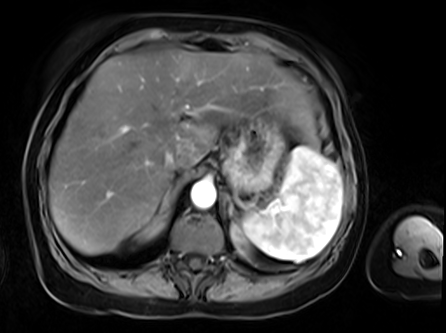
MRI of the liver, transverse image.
T1 fat-sat after contrast, arterial phase.
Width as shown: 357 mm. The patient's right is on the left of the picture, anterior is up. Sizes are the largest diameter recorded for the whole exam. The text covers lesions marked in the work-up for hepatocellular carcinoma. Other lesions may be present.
This image shows a 1.2 cm segment 8 lesion. It is darker than the liver in the arterial phase. It is cut away from its widest part here.
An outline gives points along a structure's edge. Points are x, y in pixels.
Outline of the lesion: 99,130 105,131 106,135 102,138 99,137.